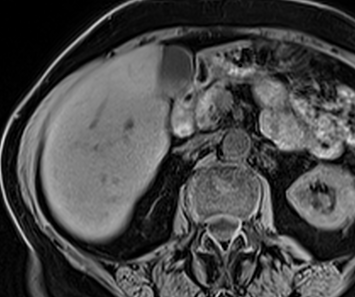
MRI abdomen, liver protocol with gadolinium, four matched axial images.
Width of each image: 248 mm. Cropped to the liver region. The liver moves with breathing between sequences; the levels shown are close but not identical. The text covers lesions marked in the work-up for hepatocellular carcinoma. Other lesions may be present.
Image 1 of 4: Unenhanced T1 fat-sat.
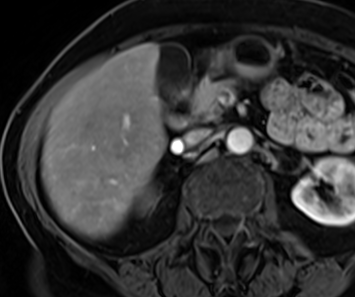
Image 2 of 4: Fat-suppressed T1, arterial phase.
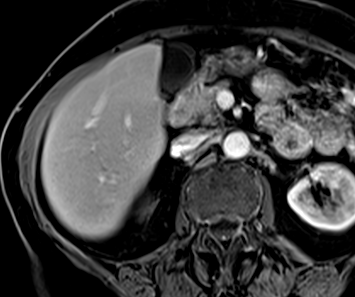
Image 3 of 4: Portal venous phase T1 with fat suppression.
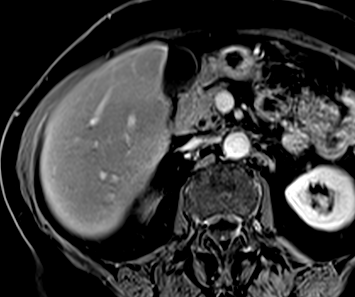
Image 4 of 4: Delayed phase T1 with fat suppression.
{"impression": "No HCC was found on this exam. Known cirrhosis."}